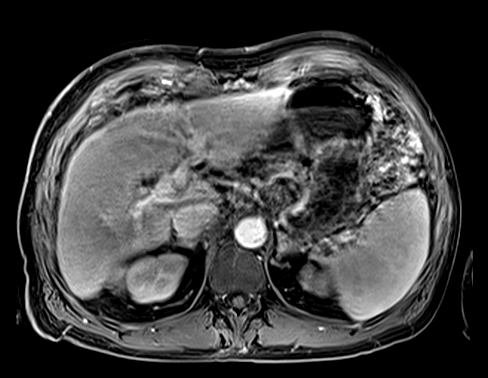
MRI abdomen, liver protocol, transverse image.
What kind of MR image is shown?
T1 fat-sat after contrast, portal venous phase.
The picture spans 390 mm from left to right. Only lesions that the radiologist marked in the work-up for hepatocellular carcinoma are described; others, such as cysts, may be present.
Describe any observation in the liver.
No HCC was found on this exam. The liver is cirrhotic.